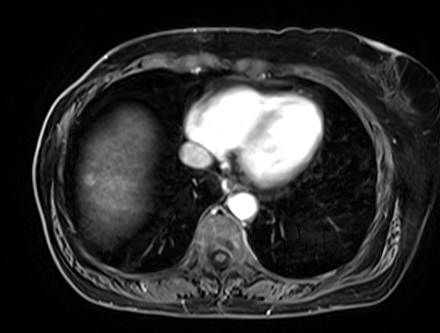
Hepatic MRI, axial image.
Fat-suppressed T1, arterial phase.
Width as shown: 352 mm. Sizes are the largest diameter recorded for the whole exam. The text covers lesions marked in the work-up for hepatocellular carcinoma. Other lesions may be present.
- Findings: A 14 mm lesion in segment VII is seen. It enhances more than the liver in the arterial phase. This slice passes off its center.
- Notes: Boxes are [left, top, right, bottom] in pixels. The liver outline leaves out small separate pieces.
- Position: The lesion lies within [87, 176, 94, 183].
- Impression: On the whole exam it was read as LI-RADS LR-5. HCC by imaging criteria.
The liver lies within [81, 107, 153, 236].